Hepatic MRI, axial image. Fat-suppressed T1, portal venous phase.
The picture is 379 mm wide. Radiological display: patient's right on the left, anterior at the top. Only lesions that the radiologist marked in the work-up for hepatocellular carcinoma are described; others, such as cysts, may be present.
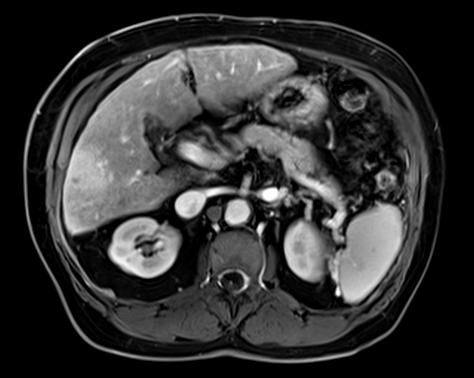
Reading: There is an observation of 6.3 cm in segments 5, 6, 7 and 8. It remains hyperintense to the liver in the portal venous phase without washout and shows no capsule. It is cut away from its widest part here.
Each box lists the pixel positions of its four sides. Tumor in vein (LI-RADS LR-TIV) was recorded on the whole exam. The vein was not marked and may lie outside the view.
Position of the observation: left=71, top=153, right=107, bottom=193.
IMPRESSION: Biopsy: hepatocellular carcinoma.